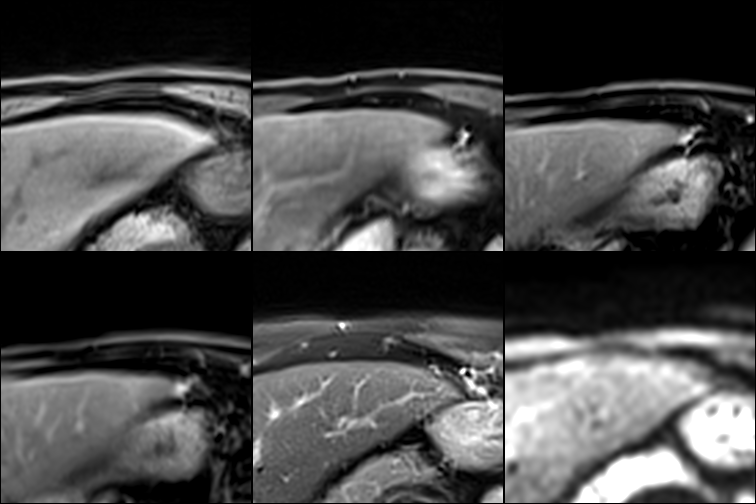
MRI abdomen, liver protocol with extracellular contrast, six enlarged views of one part of the liver in one picture.
Tiles from left to right. Upper row: pre-contrast T1; arterial phase; portal venous phase. Lower row: delayed phase; fat-suppressed T2; high-b DWI.
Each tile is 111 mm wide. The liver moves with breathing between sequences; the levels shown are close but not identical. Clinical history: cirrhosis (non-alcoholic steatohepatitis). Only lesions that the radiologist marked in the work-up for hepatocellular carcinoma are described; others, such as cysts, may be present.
Summary: This patient had no HCC.